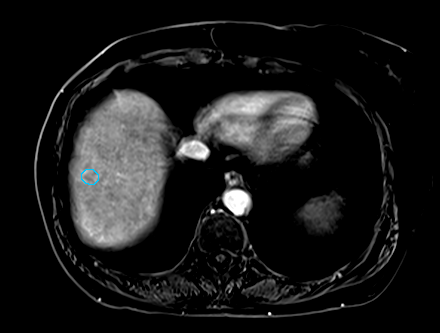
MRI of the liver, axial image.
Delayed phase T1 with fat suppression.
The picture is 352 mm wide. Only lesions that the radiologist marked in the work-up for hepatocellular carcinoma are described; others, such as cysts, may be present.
A 14 mm lesion in segment 7 is seen. It is partly darker than the liver in the delayed phase (subtle washout) and is bordered by an enhancing capsule.
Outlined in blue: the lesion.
With all sequences, the radiologist's category is LI-RADS category LR-5 (definitely HCC). Diagnosed as hepatocellular carcinoma on imaging.